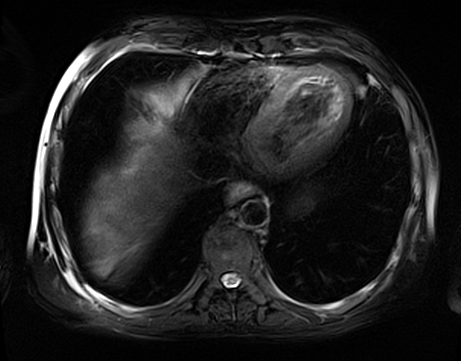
MRI abdomen, liver protocol, T2 fat-sat, seven axial slices through the liver from superior to inferior.
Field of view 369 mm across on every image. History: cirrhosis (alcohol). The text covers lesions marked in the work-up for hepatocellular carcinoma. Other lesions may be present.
Image 1
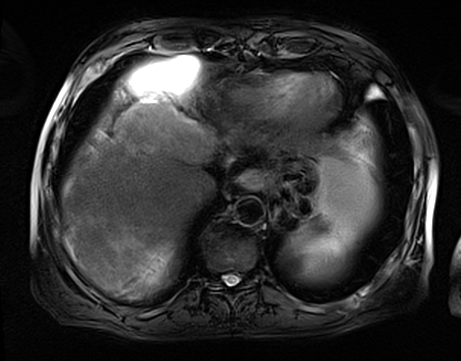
Image 2
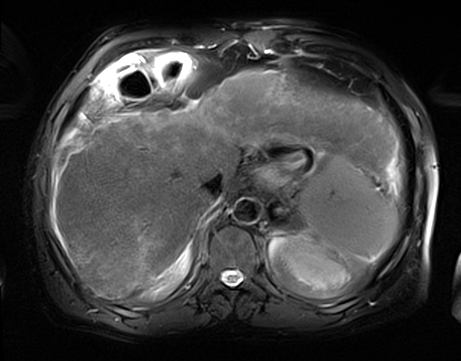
Image 3
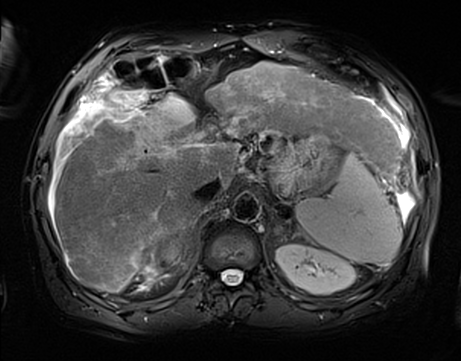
Image 4
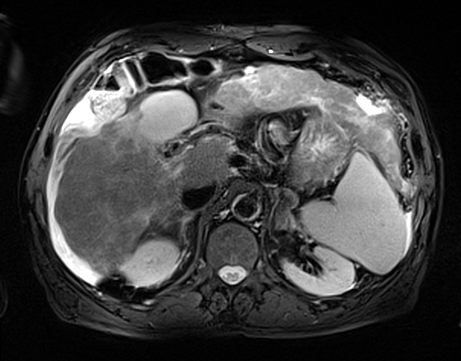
Image 5
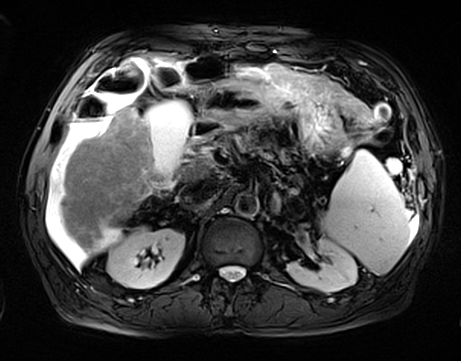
Image 6
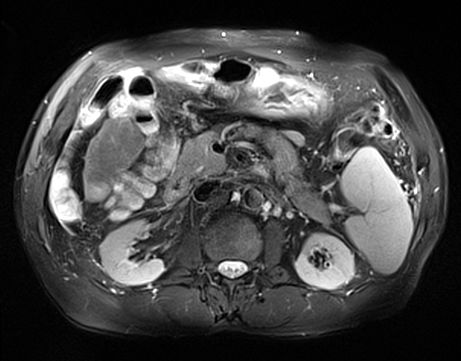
Image 7: A 23 mm lesion in segment 6 has high signal on T2.
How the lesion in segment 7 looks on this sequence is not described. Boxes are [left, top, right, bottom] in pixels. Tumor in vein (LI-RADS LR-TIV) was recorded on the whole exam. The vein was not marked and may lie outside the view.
Bounding box of the lesion in segment 6: [85, 182, 110, 201].
Impression: Two lesions marked on this exam: 23 mm segment 6 lesion, recorded as HCC; 16 mm lesion in segment 7, LR-3, presumed dysplastic nodule. Recorded pattern: single tumor; Barcelona criteria: early stage. The radiologist recorded extensive cirrhotic distortion and varices as a sign of portal hypertension.